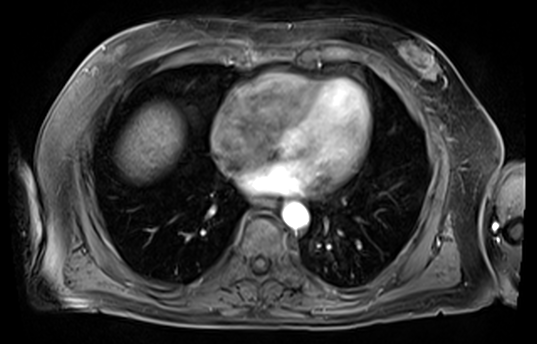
Hepatic MRI, fat-suppressed T1, arterial phase, seven axial slices through the liver from superior to inferior.
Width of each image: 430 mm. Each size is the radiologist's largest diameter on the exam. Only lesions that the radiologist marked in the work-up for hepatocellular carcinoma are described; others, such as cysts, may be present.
1.
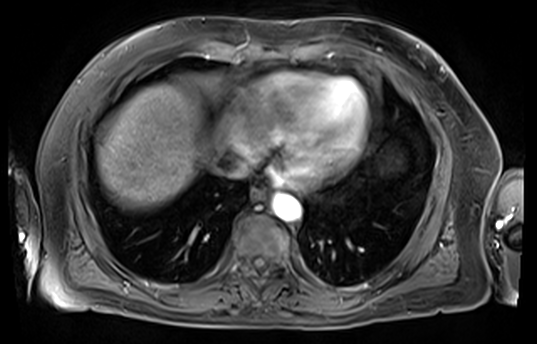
2.
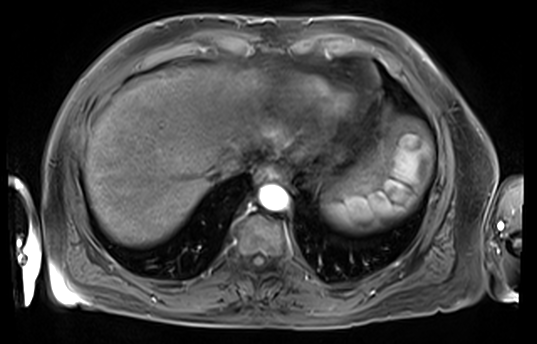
3.
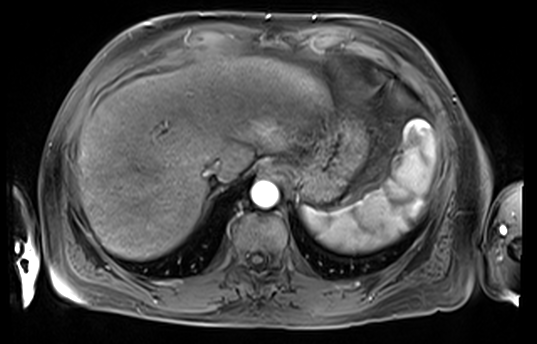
4.
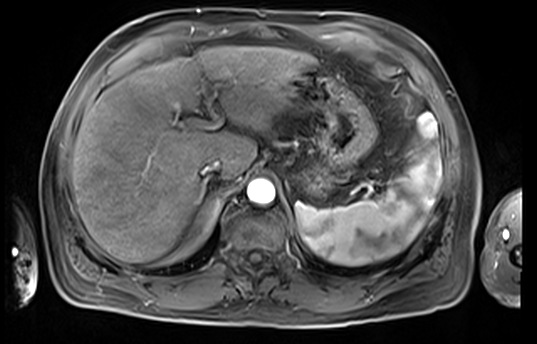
5.
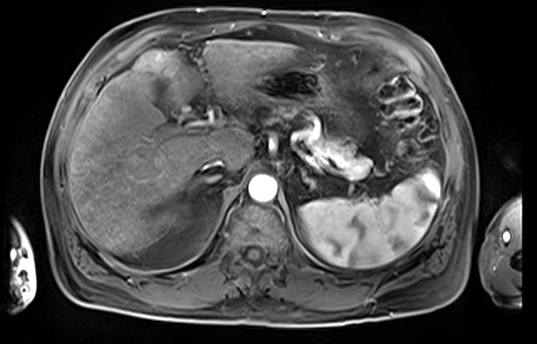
6. A 3.4 cm lesion in segment V has nearly the same signal as the liver in the arterial phase.
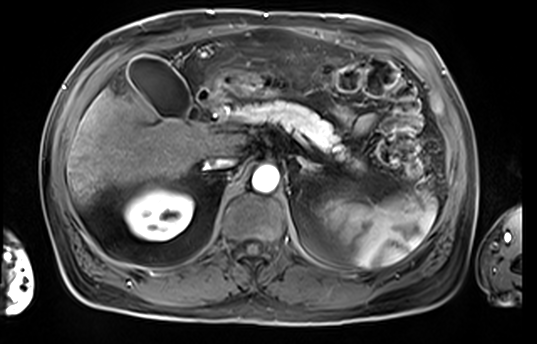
7.
{"impression": "One lesion marked on this exam: lesion of 3.4 cm in segment V, LR-5, biopsy-proven HCC. Single tumor, early stage by the Barcelona criteria. Known cirrhosis. Background liver as recorded for the exam: moderate cirrhotic distortion."}